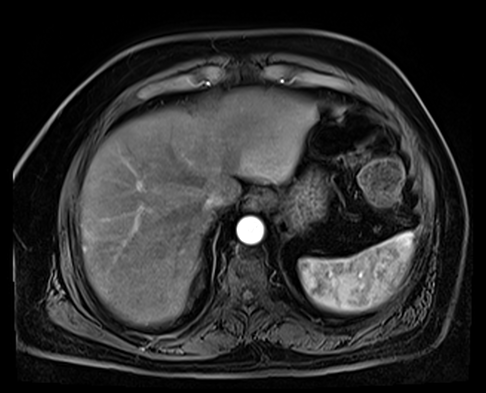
Hepatic MRI, transverse image.
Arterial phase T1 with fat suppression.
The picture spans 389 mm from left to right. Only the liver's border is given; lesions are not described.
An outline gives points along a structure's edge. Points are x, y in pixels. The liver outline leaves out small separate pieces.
The liver's border passes through (243, 95) (276, 96) (290, 101) (301, 102) (309, 107) (312, 114) (301, 131) (292, 165) (289, 170) (280, 177) (261, 177) (255, 174) (243, 174) (237, 171) (228, 171) (225, 173) (224, 175) (227, 180) (235, 188) (235, 192) (233, 195) (227, 195) (218, 190) (215, 192) (209, 192) (200, 201) (200, 204) (206, 213) (206, 217) (203, 223) (203, 229) (196, 243) (193, 272) (183, 292) (180, 304) (171, 315) (156, 321) (144, 321) (124, 315) (106, 298) (99, 287) (93, 275) (86, 253) (86, 242) (84, 240) (83, 227) (84, 204) (86, 202) (90, 174) (99, 154) (114, 135) (136, 123) (153, 117) (167, 116) (169, 114) (177, 113) (187, 108) (207, 104) (226, 96).